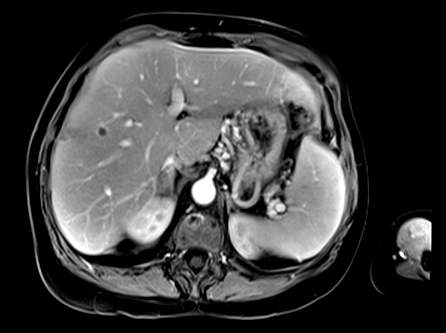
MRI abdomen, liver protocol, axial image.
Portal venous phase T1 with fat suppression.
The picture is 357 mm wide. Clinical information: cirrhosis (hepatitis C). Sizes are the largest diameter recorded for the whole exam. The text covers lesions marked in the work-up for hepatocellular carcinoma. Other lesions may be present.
Description: 12 mm nodule in segment 8. It is darker than the liver in the portal venous phase. An enhancing capsule in the portal venous phase was recorded for this lesion.
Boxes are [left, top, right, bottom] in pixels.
The nodule lies within [96, 126, 108, 138].
IMPRESSION: On the whole exam it was read as LR-4 (probably HCC). Biopsy showed moderately differentiated hepatocellular carcinoma.